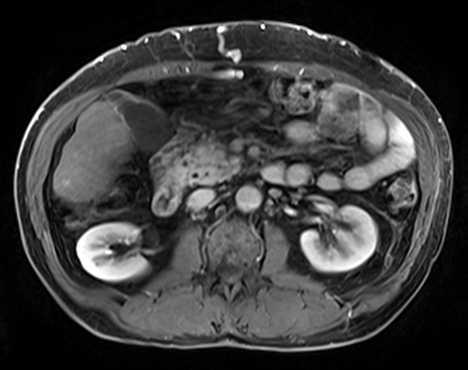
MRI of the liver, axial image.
Arterial phase T1 with fat suppression.
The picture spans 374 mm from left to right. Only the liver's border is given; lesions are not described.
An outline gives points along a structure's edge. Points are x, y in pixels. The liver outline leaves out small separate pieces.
Liver outline: 98,103 107,105 121,118 127,128 128,135 133,146 128,154 116,163 112,174 100,193 89,200 80,200 60,193 55,187 54,175 62,159 65,148 71,142 76,133 78,123 83,114.